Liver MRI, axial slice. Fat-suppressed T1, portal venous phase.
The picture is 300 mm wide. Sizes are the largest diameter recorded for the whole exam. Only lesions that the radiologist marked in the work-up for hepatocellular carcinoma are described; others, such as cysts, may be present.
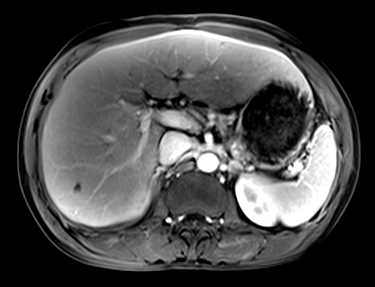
{"findings": "A 14 mm lesion in segment 5 is seen. It shows subtle washout in the portal venous phase and shows no capsule. This slice passes off its center.",
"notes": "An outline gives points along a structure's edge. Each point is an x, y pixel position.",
"position": "Outline of the lesion: 119,117 122,118 125,122 125,126 123,128 119,128 114,123 114,121.", "impression": "On the whole exam it was read as LR-5, definitely HCC. HCC by imaging criteria."}